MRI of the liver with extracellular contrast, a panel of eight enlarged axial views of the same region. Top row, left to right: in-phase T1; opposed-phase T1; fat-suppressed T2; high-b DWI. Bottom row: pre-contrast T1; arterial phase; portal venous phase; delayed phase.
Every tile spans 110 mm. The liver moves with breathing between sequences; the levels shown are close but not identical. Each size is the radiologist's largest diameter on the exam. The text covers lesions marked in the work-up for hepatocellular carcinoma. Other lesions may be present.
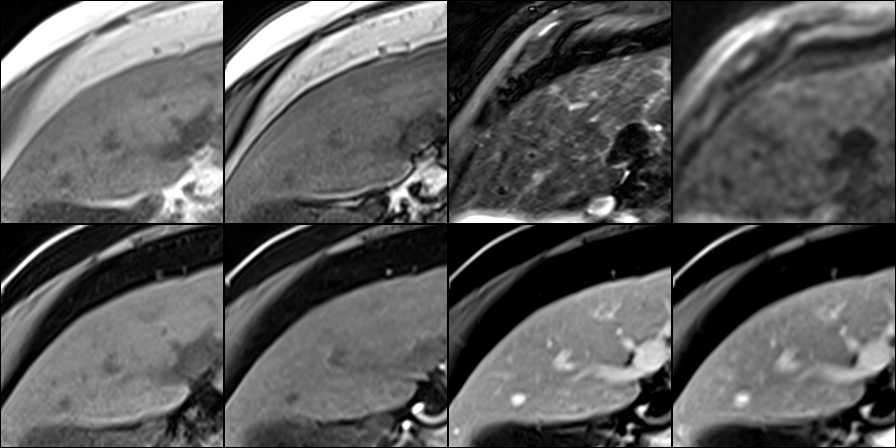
- Impression: No hepatocellular carcinoma was diagnosed in this patient. The liver is cirrhotic.